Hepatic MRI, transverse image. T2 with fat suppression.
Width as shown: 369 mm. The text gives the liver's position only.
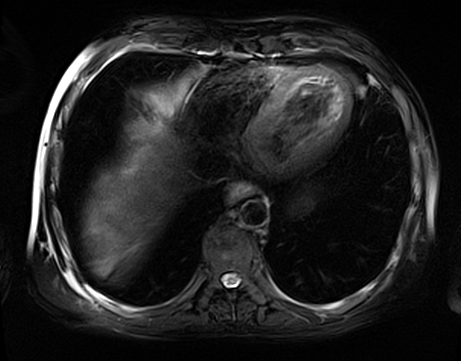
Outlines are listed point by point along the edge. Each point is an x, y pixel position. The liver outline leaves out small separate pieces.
The liver's border passes through (162, 134) (174, 134) (178, 143) (189, 154) (189, 167) (177, 198) (161, 226) (148, 236) (132, 236) (122, 230) (117, 224) (114, 218) (114, 210) (117, 202) (124, 194) (132, 180) (135, 169) (144, 154) (149, 149) (155, 137).